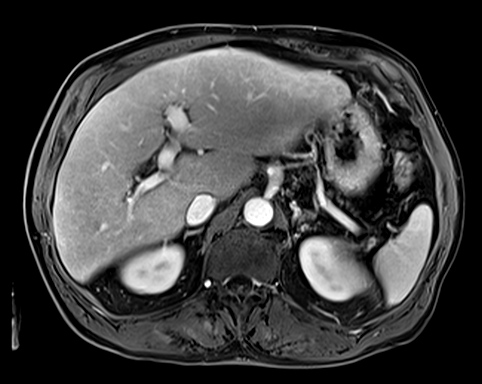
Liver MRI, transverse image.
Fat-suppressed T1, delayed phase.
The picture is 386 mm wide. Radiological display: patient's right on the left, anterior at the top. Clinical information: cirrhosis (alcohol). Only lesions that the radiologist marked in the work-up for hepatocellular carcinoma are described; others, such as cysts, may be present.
No hepatocellular carcinoma was diagnosed in this patient.